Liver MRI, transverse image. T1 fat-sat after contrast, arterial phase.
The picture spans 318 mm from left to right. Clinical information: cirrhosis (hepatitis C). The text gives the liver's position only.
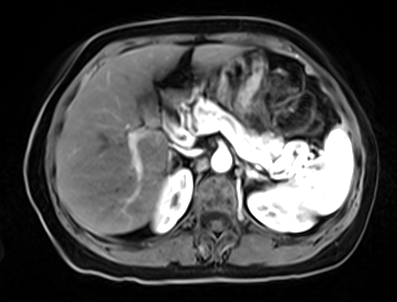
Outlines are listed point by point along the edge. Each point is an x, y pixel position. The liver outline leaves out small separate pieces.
The liver's border passes through 158,47 184,48 168,68 152,74 140,84 134,98 134,115 137,120 137,134 146,135 154,132 162,137 164,143 162,167 155,202 150,213 142,221 127,228 92,228 80,220 68,208 60,189 58,178 58,152 61,138 69,117 79,99 103,66 125,55. Another part of it: 208,46 234,46 237,48 243,48 244,50 228,60 206,67 198,64 195,57 198,48.